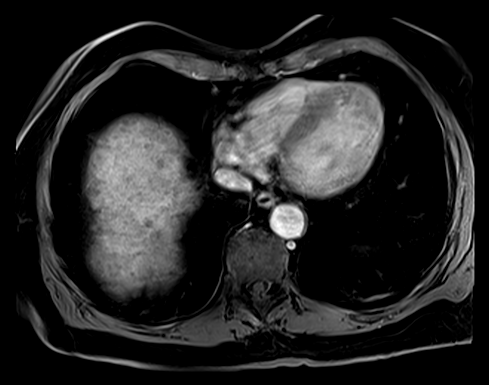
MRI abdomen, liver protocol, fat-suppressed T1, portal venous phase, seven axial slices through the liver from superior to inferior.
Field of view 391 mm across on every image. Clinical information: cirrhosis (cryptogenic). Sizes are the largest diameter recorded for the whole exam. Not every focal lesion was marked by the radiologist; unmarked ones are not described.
1.
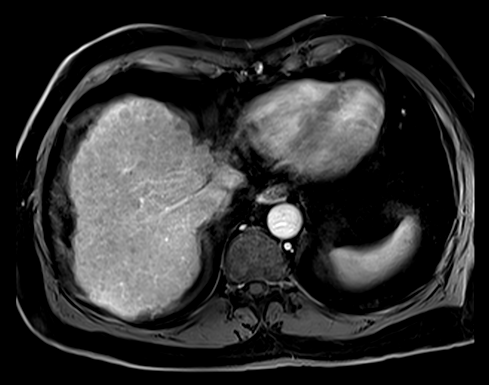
2.
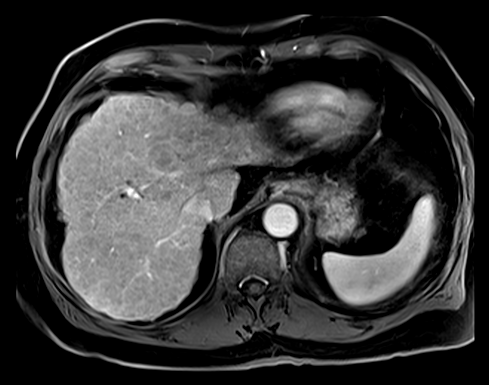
3. A lesion of 31 mm in segment IV washes out in the portal venous phase and is bordered by an enhancing capsule.
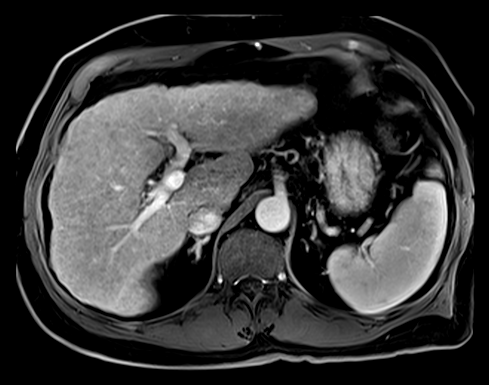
4.
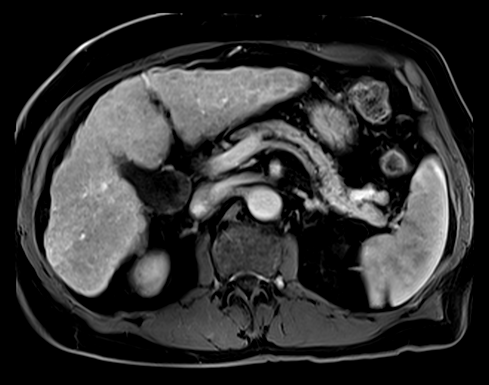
5. A lesion of 45 mm in segment IV is about isointense to the liver in the portal venous phase and has no enhancing capsule.
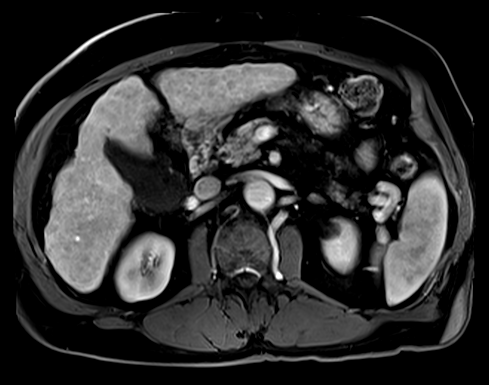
6.
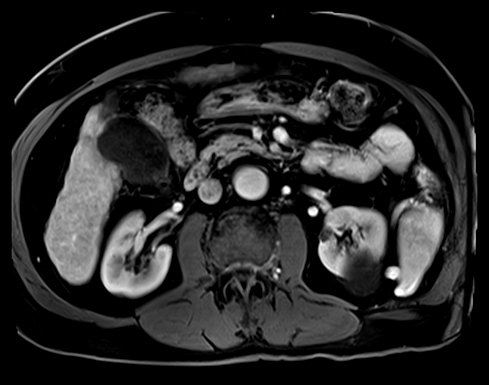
7.
Description: The lesion of 10 mm in segment II is not visible in the portal venous phase.
IMPRESSION: Three lesions marked on this exam: lesion of 10 mm in segment II, LR-3, presumed dysplastic nodule; 31 mm segment IV lesion, LR-5, HCC by imaging; lesion of 45 mm in segment IV, LR-5, HCC by imaging. Multiple tumors, beyond early stage by the Barcelona criteria. The radiologist recorded moderate cirrhotic distortion, a nodular contour and varices as a sign of portal hypertension.